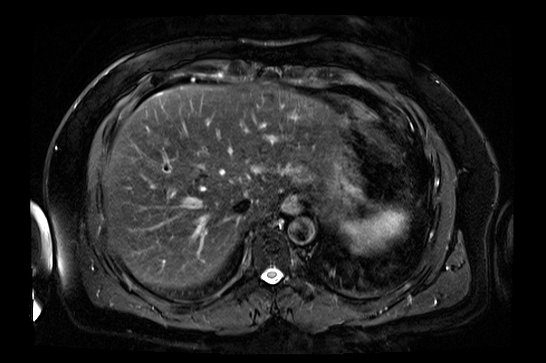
Hepatic MRI, axial slice.
Fat-suppressed T2.
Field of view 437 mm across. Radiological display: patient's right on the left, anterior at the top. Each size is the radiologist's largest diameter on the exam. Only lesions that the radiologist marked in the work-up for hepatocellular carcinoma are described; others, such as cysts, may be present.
No HCC was found on this exam. Background: cirrhosis.